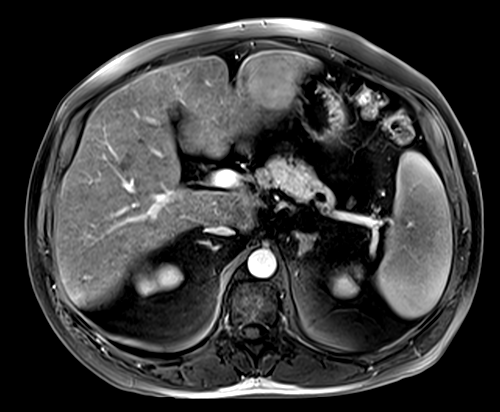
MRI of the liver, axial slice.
Portal venous phase T1 with fat suppression.
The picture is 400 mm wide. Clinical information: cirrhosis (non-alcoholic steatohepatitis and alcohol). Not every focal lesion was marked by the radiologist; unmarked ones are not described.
FINDINGS: A lesion of 4.2 cm in segment III is seen. It is brighter than the liver in the portal venous phase. An enhancing capsule in the portal venous phase was recorded for this lesion. Washout in the portal venous phase was recorded for this lesion but is not obvious on this image.
Conclusion: On the whole exam it was read as LI-RADS category LR-5 (definitely HCC). HCC by imaging criteria.